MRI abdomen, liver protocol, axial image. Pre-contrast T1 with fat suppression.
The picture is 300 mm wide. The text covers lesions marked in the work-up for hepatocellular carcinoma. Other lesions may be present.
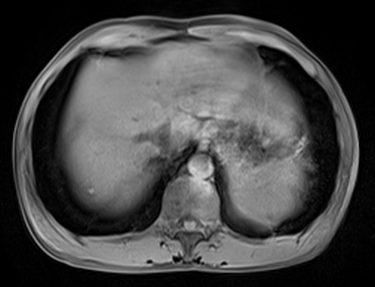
Findings: 10 mm lesion in segment 7. It is hyperintense on pre-contrast T1. It is cut away from its widest part here.
Summary: Reading of the full exam: LR-5, definitely HCC. HCC by imaging criteria.